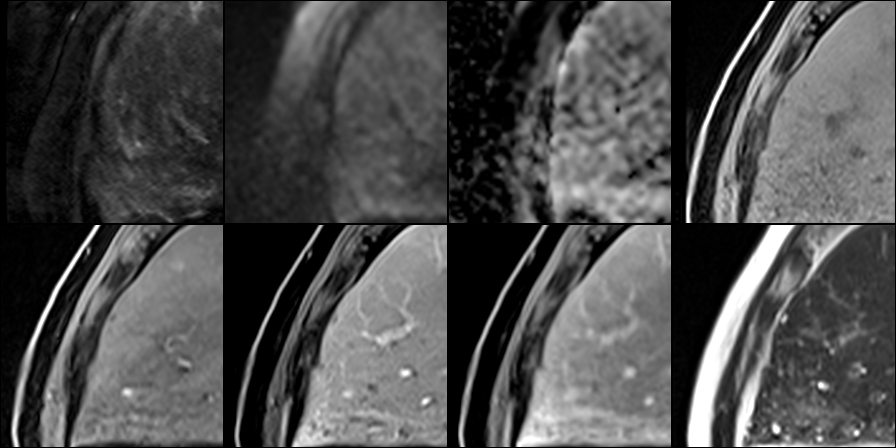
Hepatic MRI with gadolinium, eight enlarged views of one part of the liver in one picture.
Top row, left to right: fat-suppressed T2; high-b DWI; ADC map; pre-contrast T1. Bottom row: arterial phase; portal venous phase; delayed phase; T2 HASTE.
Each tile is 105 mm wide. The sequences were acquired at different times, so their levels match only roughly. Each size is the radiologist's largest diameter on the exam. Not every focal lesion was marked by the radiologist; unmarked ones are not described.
{"impression": "This patient had no HCC. Background: cirrhosis."}